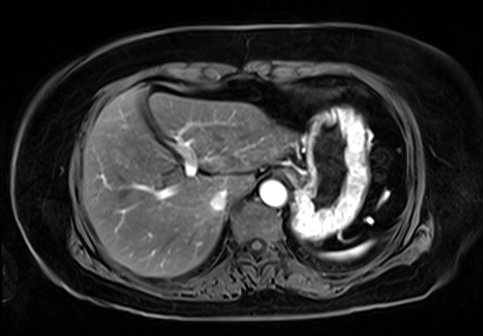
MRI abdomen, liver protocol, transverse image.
T1 fat-sat after contrast, arterial phase.
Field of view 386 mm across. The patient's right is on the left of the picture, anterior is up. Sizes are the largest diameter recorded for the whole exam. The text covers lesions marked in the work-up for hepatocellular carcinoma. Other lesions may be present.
Summary: No HCC was found on this exam. No cirrhosis was recorded.
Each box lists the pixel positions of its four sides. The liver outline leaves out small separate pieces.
Bounding box of the liver: left=83, top=87, right=253, bottom=276. A separate part of the liver in this plane: left=150, top=94, right=294, bottom=171.